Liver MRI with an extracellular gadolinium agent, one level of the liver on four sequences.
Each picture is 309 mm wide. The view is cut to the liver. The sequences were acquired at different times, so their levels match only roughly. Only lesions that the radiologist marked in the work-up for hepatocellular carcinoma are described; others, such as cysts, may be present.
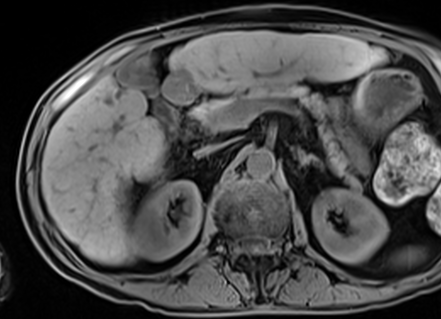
(1/4) Pre-contrast T1 with fat suppression. A 2.6 cm observation in segment 3 has low signal on pre-contrast T1.
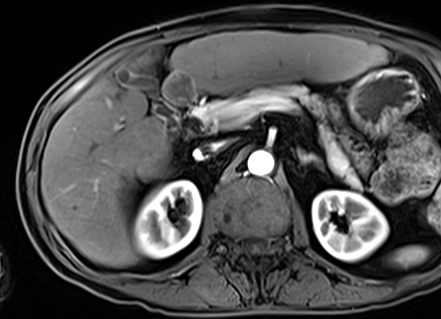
(2/4) T1 fat-sat after contrast, arterial phase. The observation is darker than the liver in the arterial phase.
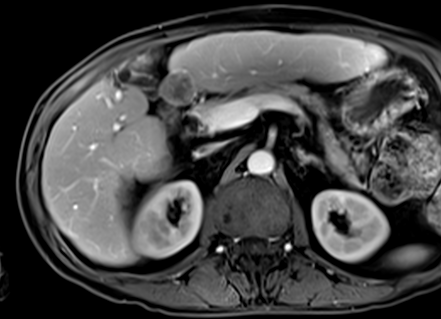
(3/4) T1 fat-sat after contrast, portal venous phase. The observation shows washout in the portal venous phase.
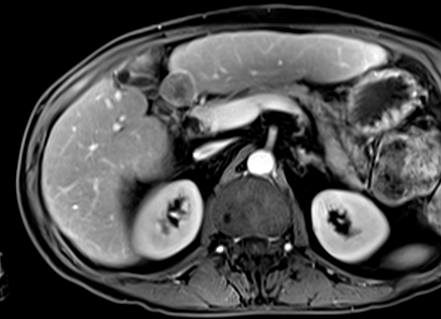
(4/4) T1 fat-sat after contrast, delayed phase. The observation shows washout in the delayed phase.
The radiologist also recorded an enhancing capsule. Arterial phase hyperenhancement was recorded for this lesion but is not obvious on these images. Major features: arterial phase hyperenhancement, washout and an enhancing capsule. LR-5, definitely HCC. Biopsy showed poorly differentiated hepatocellular carcinoma.